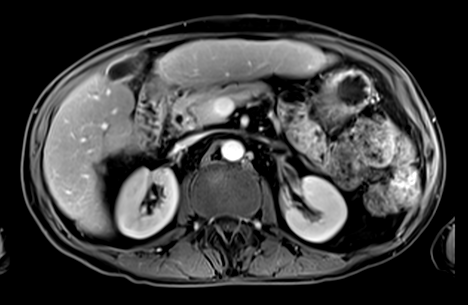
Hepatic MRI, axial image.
Delayed phase T1 with fat suppression.
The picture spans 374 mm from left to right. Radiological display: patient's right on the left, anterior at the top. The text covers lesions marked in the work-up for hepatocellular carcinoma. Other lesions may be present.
A 2.6 cm segment 3 lesion is seen. It washes out in the delayed phase. This slice passes off its center. An enhancing capsule in the delayed phase was recorded for this lesion.
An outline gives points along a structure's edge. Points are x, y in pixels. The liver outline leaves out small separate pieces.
Reading of the full exam: LI-RADS category LR-5 (definitely HCC). Biopsy: poorly differentiated hepatocellular carcinoma.
The liver's border passes through 194,38 258,38 260,40 291,40 298,43 313,44 318,49 328,53 331,56 331,59 328,64 314,73 273,74 262,79 230,83 226,86 176,88 167,97 155,100 145,119 145,128 141,142 124,149 109,152 102,162 102,176 104,178 105,194 107,196 107,227 89,227 75,221 74,218 71,218 51,198 45,181 43,149 45,132 50,121 69,96 81,84 100,75 102,77 108,77 128,89 131,93 131,110 135,114 139,114 146,98 149,95 148,89 145,86 143,74 151,59 165,50 171,49.